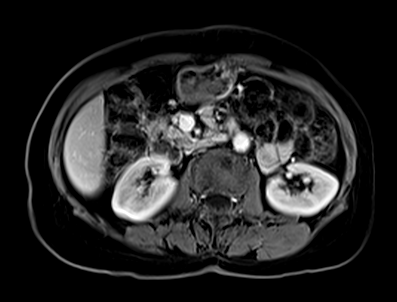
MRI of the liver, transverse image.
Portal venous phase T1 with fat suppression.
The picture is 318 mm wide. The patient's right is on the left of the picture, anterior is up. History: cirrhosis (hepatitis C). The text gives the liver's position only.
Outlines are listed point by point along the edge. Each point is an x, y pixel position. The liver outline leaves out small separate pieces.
The outline of the liver runs through (101, 93) (104, 96) (105, 153) (100, 164) (104, 169) (104, 178) (101, 187) (94, 194) (86, 195) (77, 189) (68, 174) (65, 166) (65, 144) (74, 118) (87, 102) (96, 98).